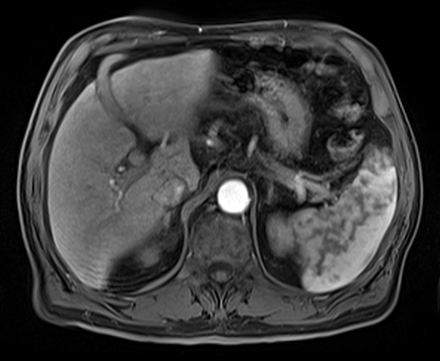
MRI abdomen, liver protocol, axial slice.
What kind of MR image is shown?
Arterial phase T1 with fat suppression.
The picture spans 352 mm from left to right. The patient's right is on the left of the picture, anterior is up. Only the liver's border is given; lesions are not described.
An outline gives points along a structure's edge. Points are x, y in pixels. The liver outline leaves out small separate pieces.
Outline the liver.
The liver's border passes through (95, 87) (104, 108) (114, 118) (120, 121) (123, 127) (131, 135) (131, 142) (123, 147) (111, 159) (104, 173) (104, 182) (110, 191) (110, 196) (112, 198) (118, 200) (131, 192) (149, 174) (155, 165) (155, 156) (157, 153) (162, 149) (177, 143) (181, 139) (186, 144) (187, 157) (196, 175) (196, 181) (191, 185) (182, 172) (171, 172) (153, 188) (148, 198) (150, 202) (159, 209) (159, 213) (144, 230) (111, 255) (102, 270) (101, 280) (99, 283) (94, 283) (81, 275) (66, 257) (56, 233) (52, 203) (52, 168) (57, 144) (69, 116) (78, 102) (88, 89). Another part of it: (198, 54) (206, 54) (209, 59) (209, 64) (202, 84) (199, 87) (190, 111) (180, 130) (162, 133) (149, 133) (147, 129) (142, 129) (133, 120) (133, 118) (121, 108) (115, 99) (112, 91) (111, 80) (117, 75) (141, 65) (172, 62) (186, 57) (193, 57).